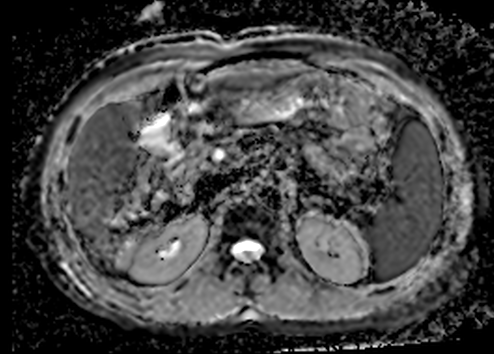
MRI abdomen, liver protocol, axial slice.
Apparent diffusion coefficient map.
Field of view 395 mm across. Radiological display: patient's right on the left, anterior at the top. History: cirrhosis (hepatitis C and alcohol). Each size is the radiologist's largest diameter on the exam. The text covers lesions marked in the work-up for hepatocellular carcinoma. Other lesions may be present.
FINDINGS: 12 mm observation in segment 5. It is visible on the ADC map.
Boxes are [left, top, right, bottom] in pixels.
Bounding box of the observation: [109, 105, 118, 115].
Summary: With all sequences, the radiologist's category is LI-RADS LR-5. HCC by imaging criteria.